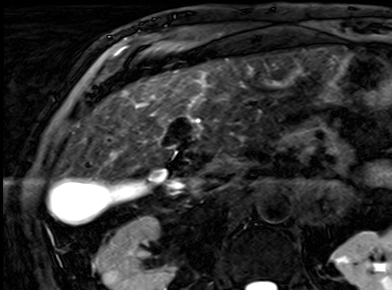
MRI abdomen, liver protocol with an extracellular gadolinium agent, seven matched axial images.
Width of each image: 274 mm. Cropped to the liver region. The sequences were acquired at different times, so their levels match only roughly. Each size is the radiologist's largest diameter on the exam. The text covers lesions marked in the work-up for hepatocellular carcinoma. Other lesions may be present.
Image 1: T2 fat-sat.
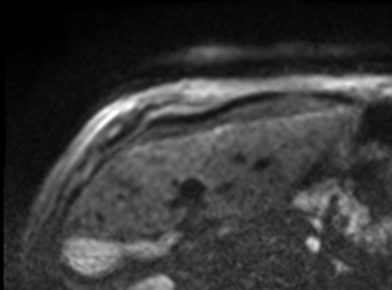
Image 2: DWI at high b-value (b = 800).
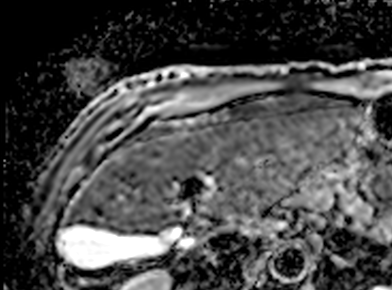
Image 3: Apparent diffusion coefficient map.
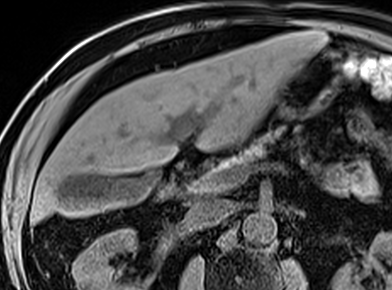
Image 4: Fat-suppressed T1 before contrast.
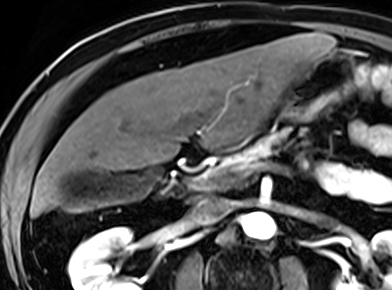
Image 5: T1 fat-sat after contrast, arterial phase.
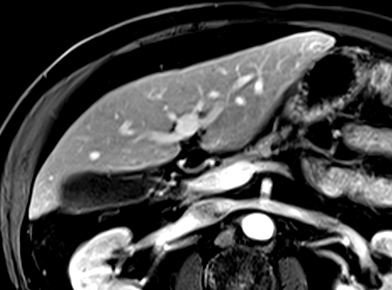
Image 6: T1 fat-sat after contrast, portal venous phase.
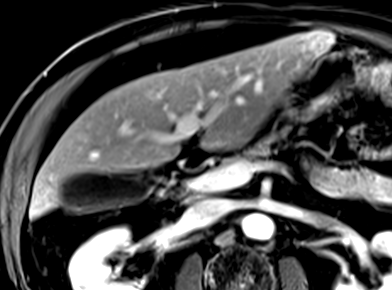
Image 7: Fat-suppressed T1, delayed phase.
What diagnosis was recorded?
No hepatocellular carcinoma was diagnosed in this patient. Known cirrhosis.